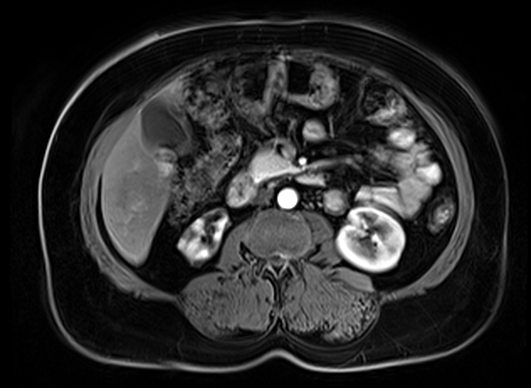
MRI abdomen, liver protocol, transverse image.
T1 fat-sat after contrast, arterial phase.
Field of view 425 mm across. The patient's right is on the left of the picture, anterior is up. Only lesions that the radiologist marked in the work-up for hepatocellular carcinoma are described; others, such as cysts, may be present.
A lesion of 18 mm in segment 5 is seen. It shows arterial phase hyperenhancement. It is cut away from its widest part here.
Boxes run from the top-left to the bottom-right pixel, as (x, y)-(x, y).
Position of the lesion: (158, 163)-(172, 177). Reading of the full exam: LR-5, definitely HCC. HCC by imaging criteria.